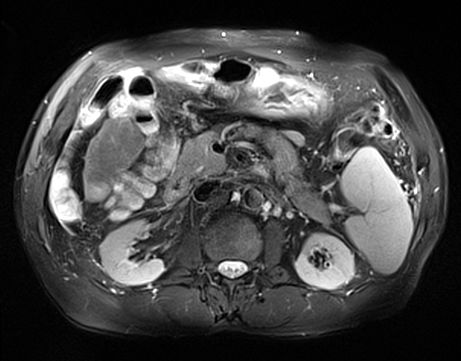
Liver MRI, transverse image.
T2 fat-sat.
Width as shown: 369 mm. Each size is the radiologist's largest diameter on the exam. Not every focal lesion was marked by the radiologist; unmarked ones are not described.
2.3 cm lesion in segment VI. It is brighter than the liver on T2.
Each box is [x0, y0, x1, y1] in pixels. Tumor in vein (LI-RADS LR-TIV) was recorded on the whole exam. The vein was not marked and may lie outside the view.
Bounding box of the lesion: [85, 182, 110, 201].